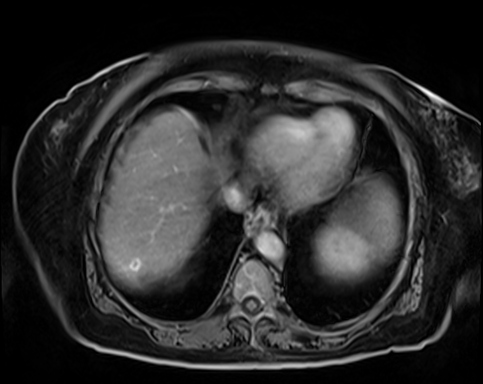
MRI of the liver, transverse image.
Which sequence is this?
Fat-suppressed T1, arterial phase.
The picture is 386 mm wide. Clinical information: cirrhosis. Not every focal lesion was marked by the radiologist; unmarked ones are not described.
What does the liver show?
1.2 cm segment VII nodule. It is hyperenhancing in the arterial phase.
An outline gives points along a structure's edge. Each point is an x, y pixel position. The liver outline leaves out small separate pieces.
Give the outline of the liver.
The outline of the liver runs through (172, 113) (180, 115) (188, 120) (198, 143) (201, 155) (207, 164) (205, 179) (206, 222) (202, 230) (197, 235) (187, 256) (173, 271) (152, 281) (140, 281) (120, 270) (109, 260) (106, 254) (105, 231) (108, 223) (108, 214) (114, 194) (115, 182) (127, 154) (156, 120) (164, 115). Another part of it: (379, 178) (382, 178) (388, 186) (398, 216) (398, 236) (396, 245) (394, 250) (385, 259) (379, 259) (376, 256) (368, 239) (360, 231) (350, 225) (336, 221) (334, 218) (338, 208) (344, 202) (360, 193) (374, 180).